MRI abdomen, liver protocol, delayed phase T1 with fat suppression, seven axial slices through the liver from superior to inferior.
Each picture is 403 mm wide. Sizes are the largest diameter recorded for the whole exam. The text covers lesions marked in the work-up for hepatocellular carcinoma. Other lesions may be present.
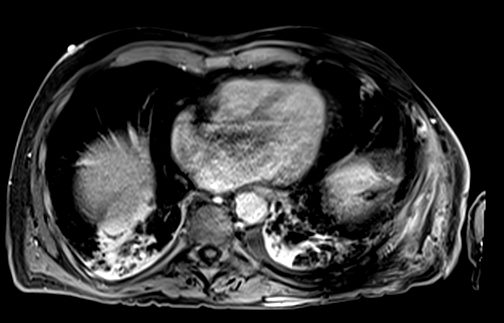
Image 1 of 7
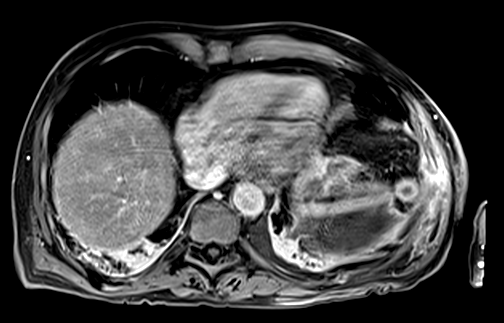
Image 2 of 7
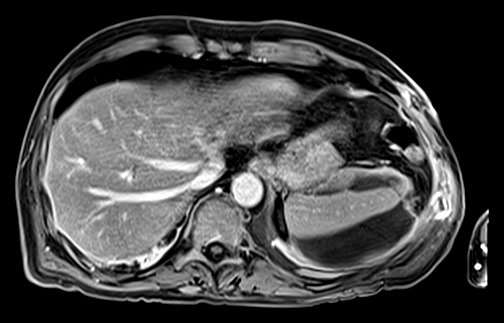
Image 3 of 7
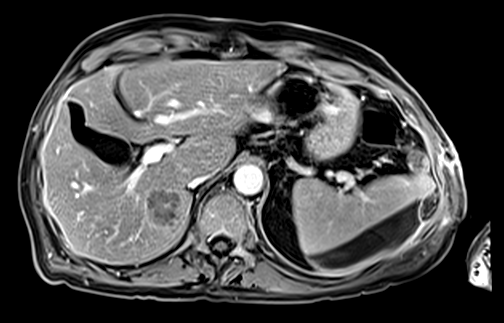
Image 4 of 7: A 35 mm segment VII lesion washes out in the delayed phase.
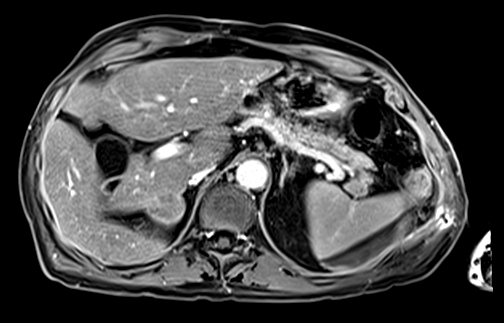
Image 5 of 7: The lesion is seen again.
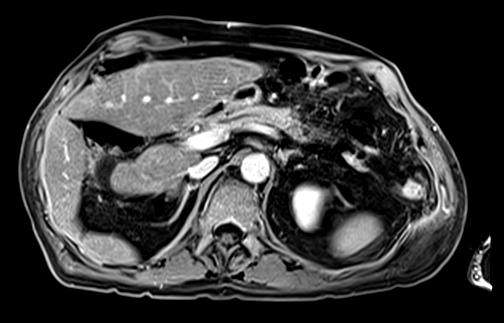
Image 6 of 7
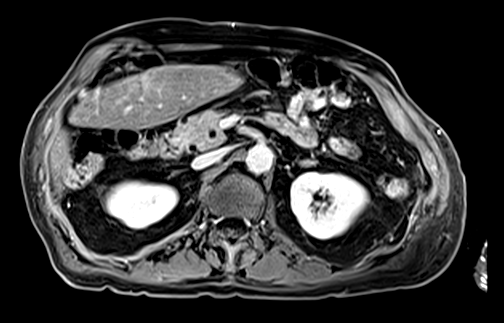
Image 7 of 7
Summary: One lesion marked on this exam: lesion of 35 mm in segment VII, LR-5, biopsy-proven HCC. Known cirrhosis. Background liver as recorded for the exam: moderate cirrhotic distortion.